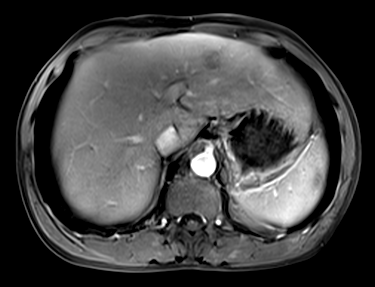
MRI of the liver, axial slice.
T1 fat-sat after contrast, portal venous phase.
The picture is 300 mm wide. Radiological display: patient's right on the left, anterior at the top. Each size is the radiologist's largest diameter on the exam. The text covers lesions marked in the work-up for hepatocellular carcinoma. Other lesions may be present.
Reading: There is an 18 mm segment 2 lesion. It shows washout in the portal venous phase. An enhancing capsule in the portal venous phase was recorded for this lesion.